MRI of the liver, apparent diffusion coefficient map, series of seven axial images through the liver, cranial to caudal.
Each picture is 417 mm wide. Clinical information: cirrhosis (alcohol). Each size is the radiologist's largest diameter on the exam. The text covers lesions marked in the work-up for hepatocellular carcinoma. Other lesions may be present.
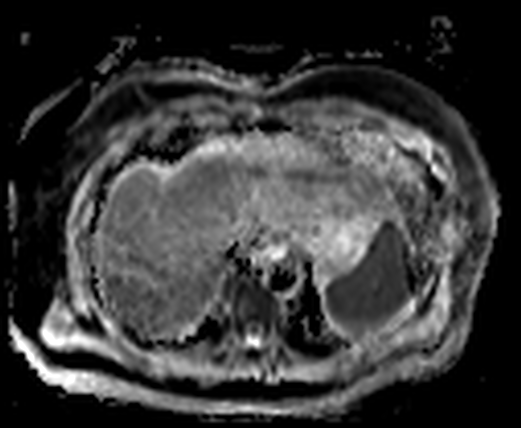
(1/7)
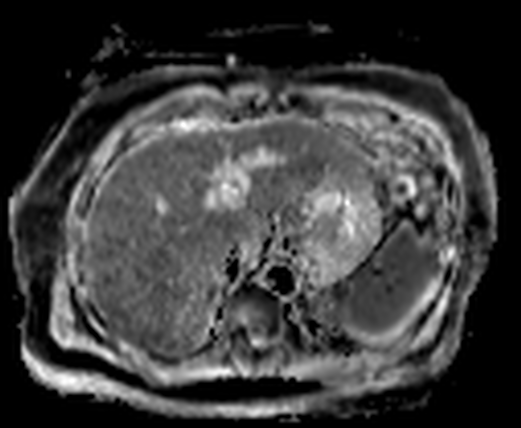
(2/7)
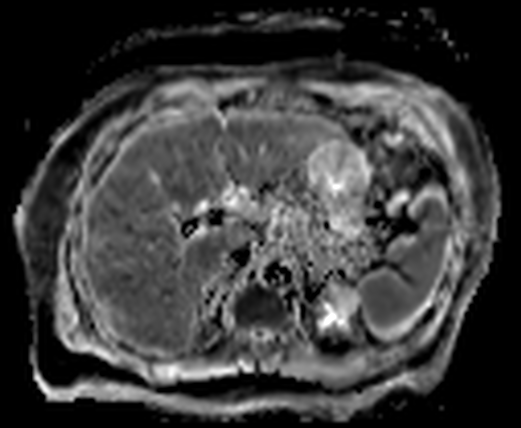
(3/7)
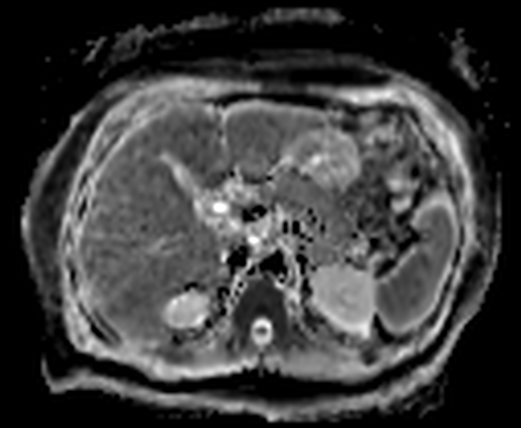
(4/7) A lesion of 25 mm in segment 3 is bright on the ADC map.
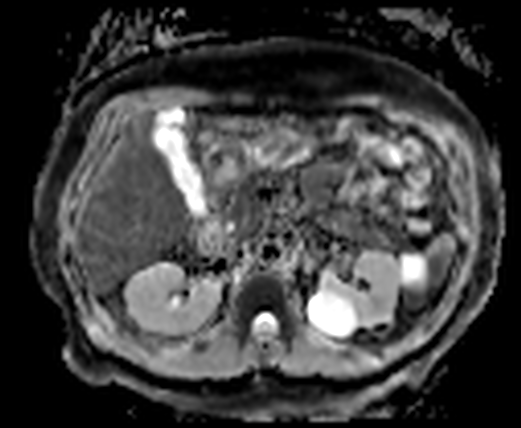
(5/7)
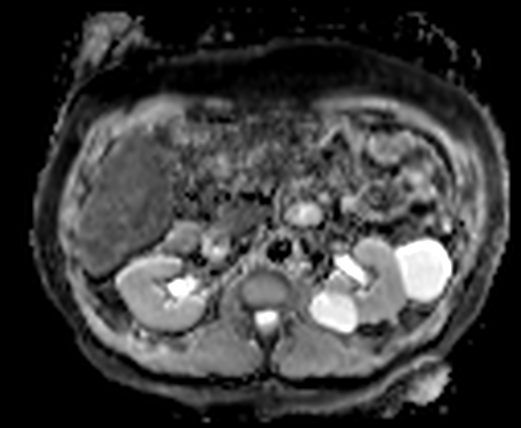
(6/7)
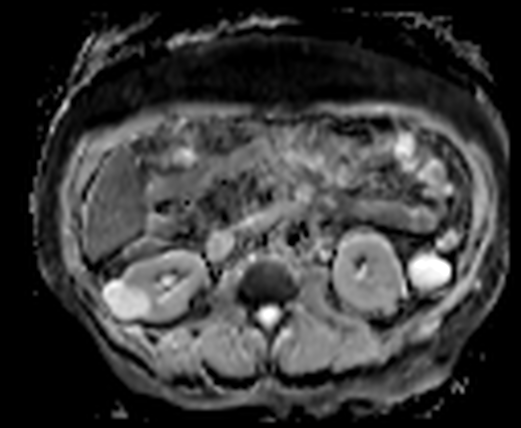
(7/7)
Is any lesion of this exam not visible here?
The 14 mm segment 5 lesion cannot be told from the liver on the ADC map. The 17 mm segment 6 lesion is not visible on the ADC map. The 15 mm lesion in segment 4 cannot be told from the liver on the ADC map. The lesion of 11 mm in segment 7 has no correlate on the ADC map.
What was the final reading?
Marked on the whole exam (five): 15 mm segment 4 lesion, LR-4, presumed dysplastic nodule; 11 mm lesion in segment 7, LR-3, presumed dysplastic nodule; 17 mm segment 6 lesion, LR-5, HCC by imaging; lesion of 14 mm in segment 5, LR-5, HCC by imaging; lesion of 25 mm in segment 3, LR-5, HCC by imaging. Recorded pattern: multiple tumors; Barcelona criteria: early stage. Background liver as recorded for the exam: moderate cirrhotic distortion and varices as a sign of portal hypertension.